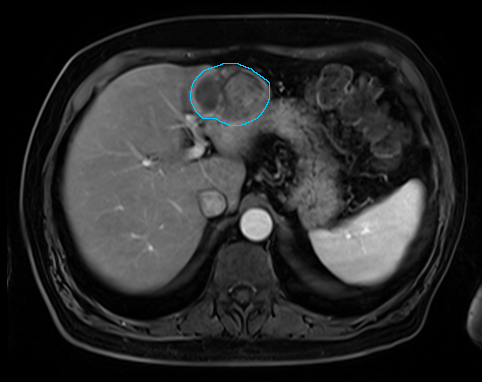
Liver MRI, axial image.
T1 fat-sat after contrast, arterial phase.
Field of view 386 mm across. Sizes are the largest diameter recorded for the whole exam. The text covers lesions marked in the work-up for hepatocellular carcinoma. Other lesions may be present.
- Findings: There is a lesion of 6.2 cm in segments 2 and 3. It is darker than the liver in the arterial phase. The radiologist also recorded arterial phase hyperenhancement, which is hard to see on this image.
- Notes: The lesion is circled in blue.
- Impression: With all sequences, the radiologist's category is LI-RADS LR-5. HCC by imaging criteria.